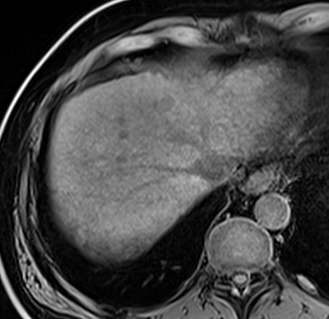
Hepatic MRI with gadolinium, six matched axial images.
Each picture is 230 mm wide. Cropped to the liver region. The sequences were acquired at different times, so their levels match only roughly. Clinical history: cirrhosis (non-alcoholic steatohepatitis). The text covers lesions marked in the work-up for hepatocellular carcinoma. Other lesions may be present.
Image 1 of 6: Unenhanced T1 fat-sat. A 1.2 cm observation in segment 4 is darker than the liver on pre-contrast T1.
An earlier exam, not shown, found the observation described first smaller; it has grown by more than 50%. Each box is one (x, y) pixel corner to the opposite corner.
Position of the observation in segment 4: (159, 96) to (175, 112).
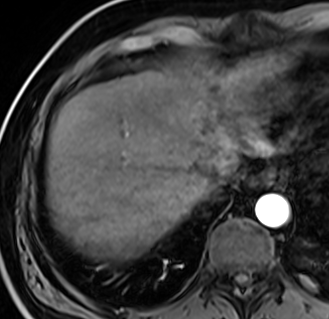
Image 2 of 6: First of three arterial acquisitions.
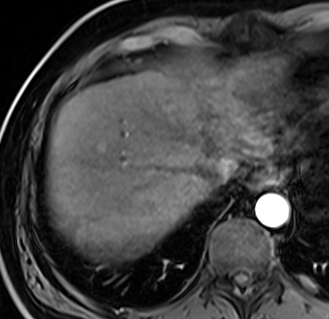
Image 3 of 6: Second of three arterial acquisitions.
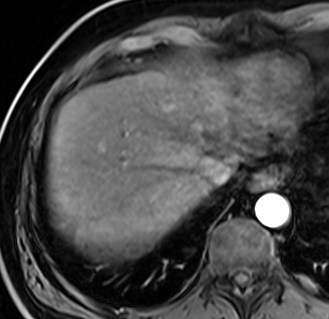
Image 4 of 6: Arterial phase, third of three in one breath-hold. The observation in segment 4 enhances more than the liver in the arterial phase. Position of the observation in segment 4: (161, 95) to (175, 110).
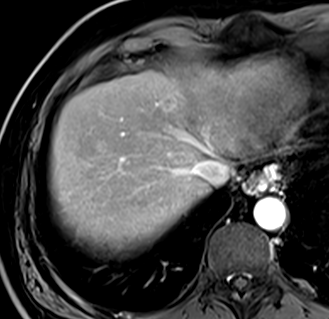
Image 5 of 6: Fat-suppressed T1, portal venous phase. The observation in segment 4 has nearly the same signal as the liver in the portal venous phase and is bordered by an enhancing capsule. Bounding box of the observation in segment 4: (161, 95) to (175, 111).
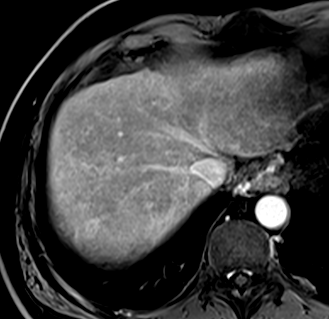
Image 6 of 6: T1 fat-sat after contrast, delayed phase. The observation in segment 4 is about isointense to the liver in the delayed phase and has an enhancing capsule. The observation in segment 4 lies within (159, 94) to (171, 108).
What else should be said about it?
Washout was recorded for this lesion and is subtle at most on these images.
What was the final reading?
1.2 cm observation in segment 4. Major features: arterial phase hyperenhancement, washout, an enhancing capsule and threshold growth. LI-RADS LR-5. Diagnosed as hepatocellular carcinoma on imaging. A further observation of 9 mm in segment 8 is also in view (LR-3, presumed dysplastic nodule).